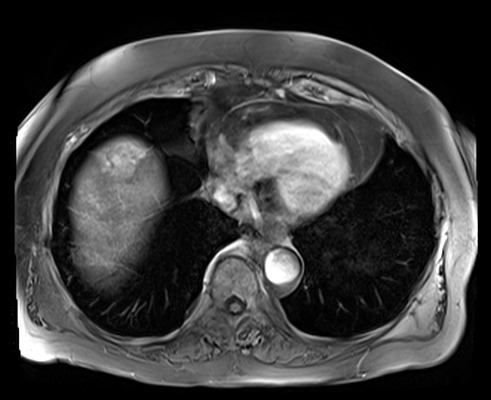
MRI abdomen, liver protocol, transverse image.
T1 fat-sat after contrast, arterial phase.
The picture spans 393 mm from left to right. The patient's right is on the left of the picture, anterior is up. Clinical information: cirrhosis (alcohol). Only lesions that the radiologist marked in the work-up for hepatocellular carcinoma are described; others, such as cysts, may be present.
FINDINGS: There is a 57 mm observation in segment 8. It enhances more than the liver in the arterial phase. This slice passes off its center.
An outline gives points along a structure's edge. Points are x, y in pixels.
Outline of the observation: 123,141 134,141 144,151 144,156 138,159 137,166 132,175 129,177 120,178 104,174 96,164 96,158 98,154 111,145.
Summary: With all sequences, the radiologist's category is LR-5 (definitely HCC). HCC by imaging criteria.